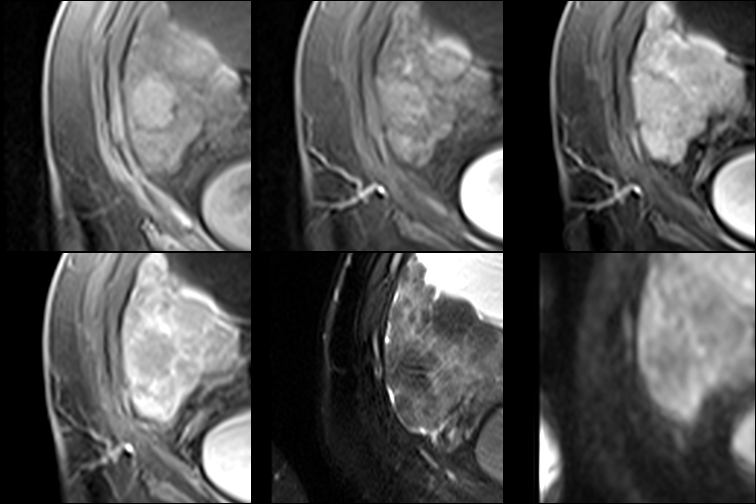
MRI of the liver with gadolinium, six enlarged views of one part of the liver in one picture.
Tiles from left to right. Upper row: pre-contrast T1; arterial phase; portal venous phase. Lower row: delayed phase; fat-suppressed T2; high-b DWI.
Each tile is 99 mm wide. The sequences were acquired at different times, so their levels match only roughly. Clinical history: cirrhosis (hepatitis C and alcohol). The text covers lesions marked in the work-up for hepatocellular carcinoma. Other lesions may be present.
Findings: This image shows a 21 mm segment 6 lesion. It is brighter than the liver on pre-contrast T1. It is visible in the arterial phase. It shows washout in the delayed phase. It cannot be told from the liver in the portal venous phase or on high b-value diffusion.
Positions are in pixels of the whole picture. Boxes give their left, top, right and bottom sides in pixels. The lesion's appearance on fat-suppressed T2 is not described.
On the delayed phase tile, the 21 mm lesion in segment 6 lies within left=133, top=333, right=176, bottom=379. On the pre-contrast T1 tile, the 21 mm lesion in segment 6 lies within left=132, top=77, right=175, bottom=129.
Conclusion: Lesion of 21 mm in segment 6. LR-5 (definitely HCC). Diagnosed as hepatocellular carcinoma on imaging. Also in view: an 18 mm lesion in segment 6 (LR-5, HCC by imaging).